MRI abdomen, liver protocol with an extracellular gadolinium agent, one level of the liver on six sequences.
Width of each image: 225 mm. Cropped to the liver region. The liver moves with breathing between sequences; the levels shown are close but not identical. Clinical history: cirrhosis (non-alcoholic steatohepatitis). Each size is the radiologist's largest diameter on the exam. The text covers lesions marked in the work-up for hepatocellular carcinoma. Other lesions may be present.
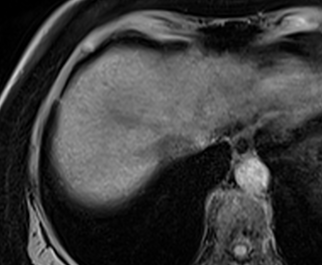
Image 1 of 6: Unenhanced T1 fat-sat. The 13 mm segment 8 lesion cannot be told from the liver on pre-contrast T1.
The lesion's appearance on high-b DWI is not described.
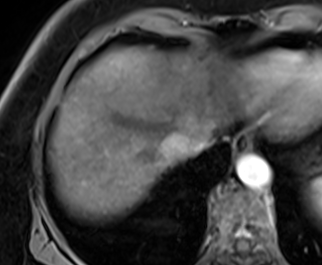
Image 2 of 6: Fat-suppressed T1, arterial phase. The lesion shows arterial phase hyperenhancement.
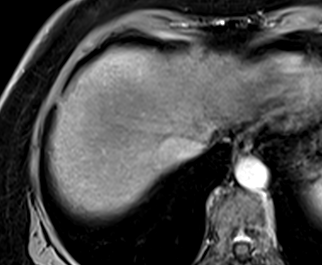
Image 3 of 6: Fat-suppressed T1, portal venous phase. The lesion has no correlate in the portal venous phase.
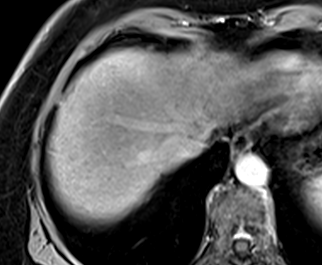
Image 4 of 6: T1 fat-sat after contrast, delayed phase. The lesion is not visible in the delayed phase.
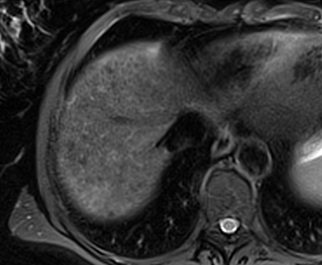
Image 5 of 6: Fat-suppressed T2. The lesion cannot be told from the liver on T2.
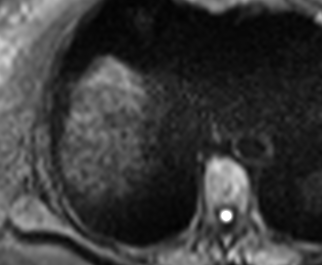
Image 6 of 6: DWI at high b-value, b800.
It is small, is seen only after contrast and enhances in the arterial phase without washout, which fits nodule-like arterial phase hyperenhancement (NAPH). Major features: arterial phase hyperenhancement. LR-3, intermediate probability of malignancy. The radiologist's working diagnosis was a dysplastic nodule.